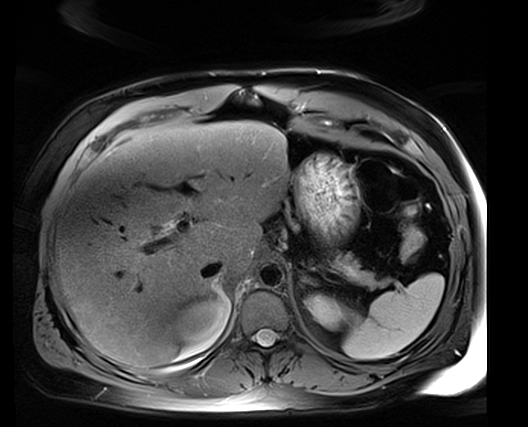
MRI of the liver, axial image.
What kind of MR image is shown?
Fat-suppressed T2.
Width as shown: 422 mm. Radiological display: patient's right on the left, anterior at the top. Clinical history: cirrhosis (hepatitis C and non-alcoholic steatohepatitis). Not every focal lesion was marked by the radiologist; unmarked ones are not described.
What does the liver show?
No HCC was found on this exam.